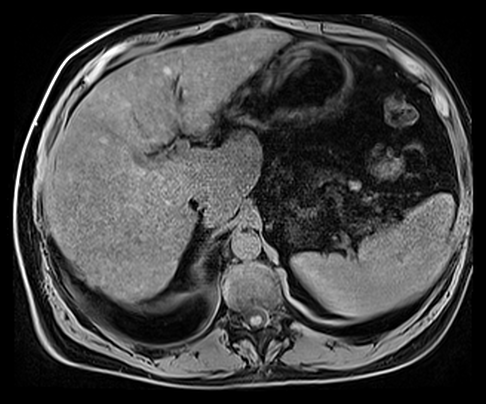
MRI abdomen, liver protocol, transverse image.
Fat-suppressed T1 before contrast.
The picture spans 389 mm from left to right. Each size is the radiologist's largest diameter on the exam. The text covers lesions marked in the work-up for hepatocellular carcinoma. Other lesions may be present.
IMPRESSION: This patient had no HCC. Known cirrhosis.